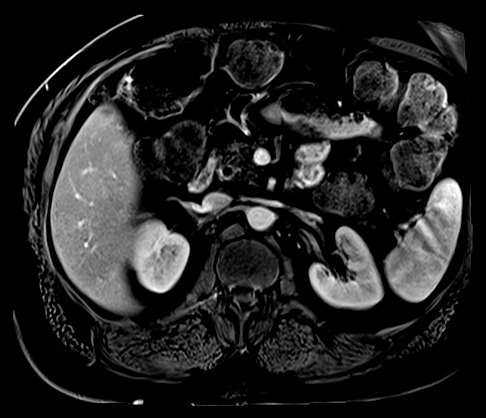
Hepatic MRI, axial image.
Portal venous phase T1 with fat suppression.
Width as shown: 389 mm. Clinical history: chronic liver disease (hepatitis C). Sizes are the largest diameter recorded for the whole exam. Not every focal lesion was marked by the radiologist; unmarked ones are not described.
This patient had no HCC.
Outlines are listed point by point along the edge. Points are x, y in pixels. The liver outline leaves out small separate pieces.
The outline of the liver runs through 99,110 112,110 119,117 128,135 129,148 131,150 135,168 140,174 140,203 135,214 134,233 129,241 125,258 126,280 132,295 140,305 141,310 138,313 127,313 114,309 101,300 93,297 86,291 69,271 69,268 59,251 53,233 54,201 60,179 62,177 63,168 78,135 86,126 87,122.